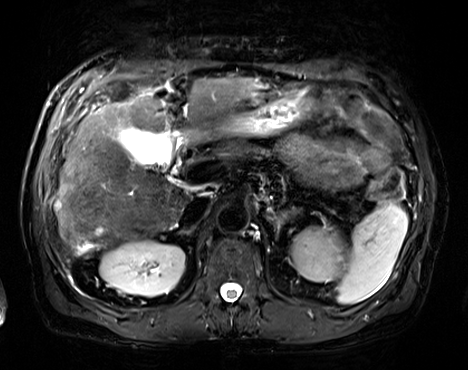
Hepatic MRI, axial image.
Fat-suppressed T2.
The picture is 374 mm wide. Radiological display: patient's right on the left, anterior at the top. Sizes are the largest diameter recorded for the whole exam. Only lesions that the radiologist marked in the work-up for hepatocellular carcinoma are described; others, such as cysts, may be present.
Lesion of 10 mm in segment VI. It is brighter than the liver on T2.
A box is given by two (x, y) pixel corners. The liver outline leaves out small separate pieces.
Position of the lesion: (95, 225)-(102, 237). With all sequences, the radiologist's category is LR-2 (probably benign). Recorded as a hemangioma.
The liver lies within (56, 95)-(183, 244). Another part of it: (191, 80)-(254, 121).